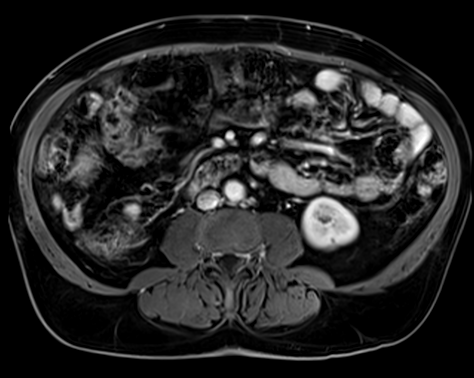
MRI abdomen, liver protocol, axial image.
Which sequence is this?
T1 fat-sat after contrast, portal venous phase.
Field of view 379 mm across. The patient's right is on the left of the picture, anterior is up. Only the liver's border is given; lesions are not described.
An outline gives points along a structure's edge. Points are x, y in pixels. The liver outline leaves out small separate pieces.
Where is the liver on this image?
Liver outline: 87,153 91,156 92,165 89,172 86,175 83,175 78,171 78,162 81,156.